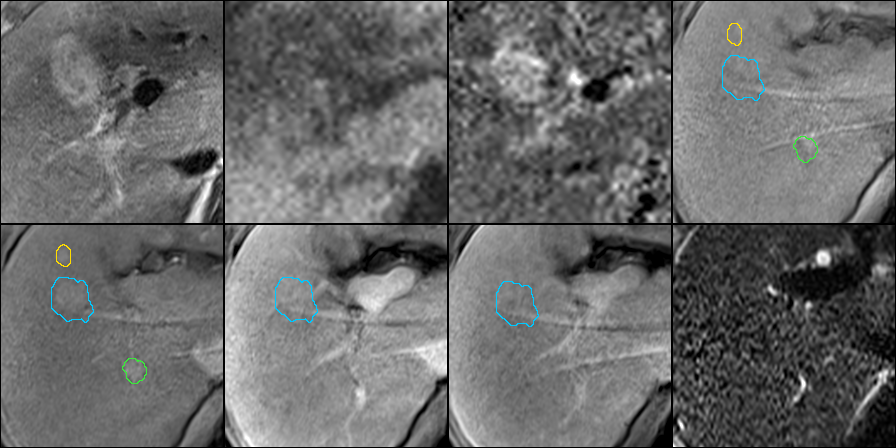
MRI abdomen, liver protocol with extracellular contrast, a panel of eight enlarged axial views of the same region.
Tiles from left to right. Upper row: fat-suppressed T2; high-b DWI; ADC map; pre-contrast T1. Lower row: arterial phase; portal venous phase; delayed phase; T2 HASTE.
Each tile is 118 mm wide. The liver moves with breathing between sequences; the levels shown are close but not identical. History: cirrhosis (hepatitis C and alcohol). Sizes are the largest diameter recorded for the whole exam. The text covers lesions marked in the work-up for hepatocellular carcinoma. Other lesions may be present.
Description: A segment 8 lesion is seen. It has nearly the same signal as the liver on pre-contrast T1. It shows arterial phase hyperenhancement. It has nearly the same signal as the liver in the portal venous phase. It is partly darker than the liver in the delayed phase (subtle washout). It has no correlate on high b-value diffusion. An enhancing capsule was recorded for this lesion.
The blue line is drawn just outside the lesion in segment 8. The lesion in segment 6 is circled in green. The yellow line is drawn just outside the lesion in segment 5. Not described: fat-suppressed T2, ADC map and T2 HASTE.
Conclusion: Lesion in segment 8. Major LI-RADS features recorded: arterial phase hyperenhancement, washout and an enhancing capsule. LI-RADS LR-5. HCC by imaging criteria. Another marked finding is an 11 mm lesion in segment 6 (LR-3, presumed dysplastic nodule). Also in view: a lesion in segment 5 (LR-3, presumed dysplastic nodule).